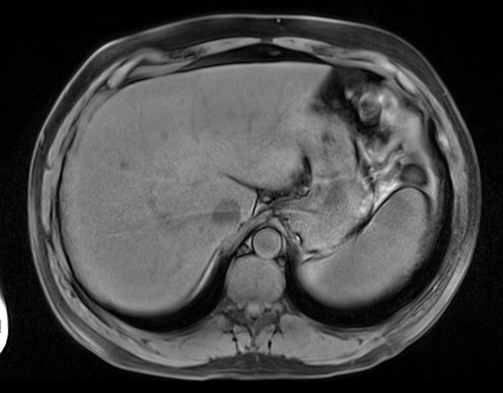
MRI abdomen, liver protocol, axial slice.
Fat-suppressed T1 before contrast.
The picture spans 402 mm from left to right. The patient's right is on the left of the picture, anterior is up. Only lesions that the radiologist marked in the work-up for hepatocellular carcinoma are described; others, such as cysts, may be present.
Findings: This image shows a 22 mm segment VIII lesion. It has nearly the same signal as the liver on pre-contrast T1. This slice passes off its center.
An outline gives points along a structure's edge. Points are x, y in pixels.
The outline of the lesion runs through 111,153 118,154 120,156 118,171 111,170 105,163 105,157.
Conclusion: Reading of the full exam: LR-3 (intermediate probability of malignancy). Biopsy showed a dysplastic nodule.